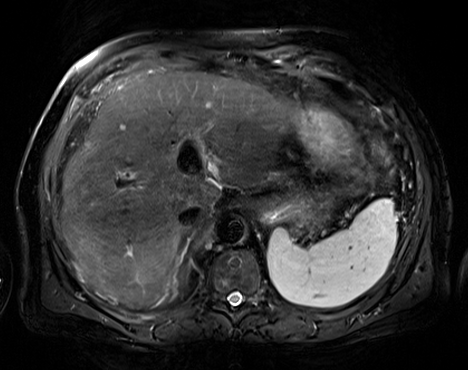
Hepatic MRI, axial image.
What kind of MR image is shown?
Fat-suppressed T2.
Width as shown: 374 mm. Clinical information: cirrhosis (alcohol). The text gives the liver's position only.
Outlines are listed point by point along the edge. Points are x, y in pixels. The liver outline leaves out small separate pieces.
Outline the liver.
The liver's border passes through 178,75 237,81 241,84 258,88 282,100 284,102 284,121 281,132 278,136 276,167 267,176 254,181 235,183 222,182 220,184 219,194 207,214 203,213 201,206 198,203 177,212 174,215 174,219 185,229 185,231 175,248 171,280 151,301 144,304 136,304 125,300 119,300 105,294 87,277 80,267 67,238 66,213 64,210 64,202 66,199 64,196 66,190 66,175 72,158 82,141 97,121 122,95 135,87 145,85 153,80.